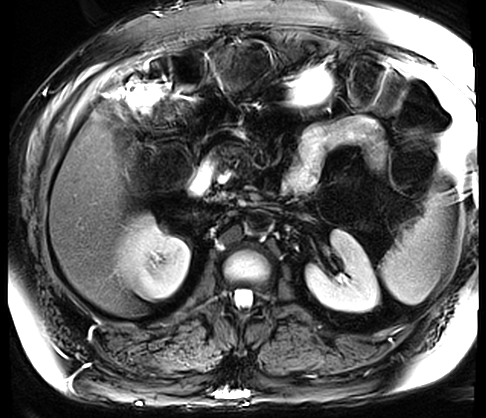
MRI abdomen, liver protocol, axial image.
T2 with fat suppression.
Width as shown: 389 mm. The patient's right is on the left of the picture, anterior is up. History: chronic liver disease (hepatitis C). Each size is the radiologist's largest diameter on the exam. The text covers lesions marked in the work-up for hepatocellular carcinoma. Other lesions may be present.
- Impression: This patient had no HCC.
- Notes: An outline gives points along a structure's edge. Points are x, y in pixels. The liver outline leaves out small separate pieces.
The outline of the liver runs through (90, 128) (106, 133) (109, 159) (121, 194) (120, 218) (111, 243) (111, 272) (121, 292) (135, 304) (135, 313) (118, 312) (109, 307) (103, 306) (88, 292) (86, 292) (67, 268) (52, 231) (52, 211) (54, 209) (55, 196) (57, 194) (61, 172) (78, 145) (81, 143) (87, 130).